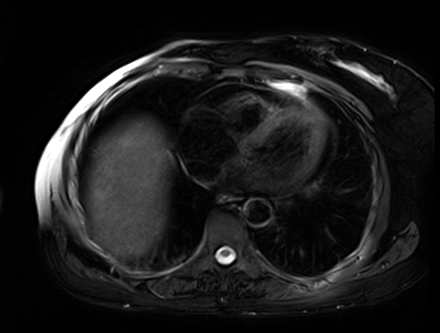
MRI abdomen, liver protocol, axial image.
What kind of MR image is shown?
T2 with fat suppression.
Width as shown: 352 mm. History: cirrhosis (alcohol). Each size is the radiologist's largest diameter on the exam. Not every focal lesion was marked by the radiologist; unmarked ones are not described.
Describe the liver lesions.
There is a 1.4 cm segment 7 observation. It is slightly brighter than the liver on T2.
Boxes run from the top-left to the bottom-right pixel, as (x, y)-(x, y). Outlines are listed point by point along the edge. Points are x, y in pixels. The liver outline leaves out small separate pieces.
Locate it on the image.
The observation lies within (95, 188)-(106, 199).
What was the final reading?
With all sequences, the radiologist's category is LR-5, definitely HCC. Diagnosed as hepatocellular carcinoma on imaging.
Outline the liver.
The liver's border passes through (133, 119) (144, 119) (156, 127) (162, 136) (170, 162) (170, 185) (167, 205) (155, 227) (155, 231) (149, 243) (142, 251) (115, 248) (101, 240) (92, 223) (92, 211) (90, 209) (89, 202) (90, 173) (98, 150) (116, 127).